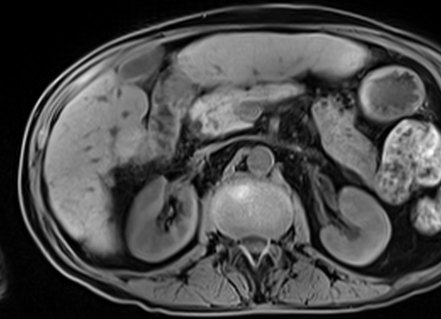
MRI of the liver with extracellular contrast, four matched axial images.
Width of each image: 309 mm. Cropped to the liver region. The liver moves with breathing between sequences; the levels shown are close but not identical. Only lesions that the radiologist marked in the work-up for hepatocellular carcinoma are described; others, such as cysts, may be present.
Image 1 of 4: Pre-contrast T1 with fat suppression. A lesion of 26 mm in segment 3 has low signal on pre-contrast T1.
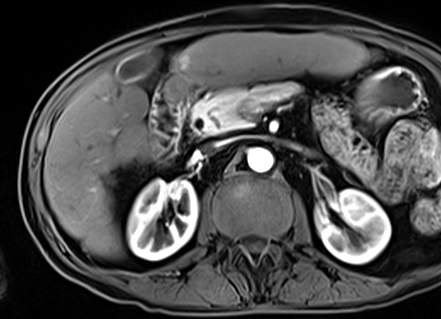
Image 2 of 4: Arterial phase T1 with fat suppression. The 26 mm lesion in segment 3 shows faint arterial phase hyperenhancement.
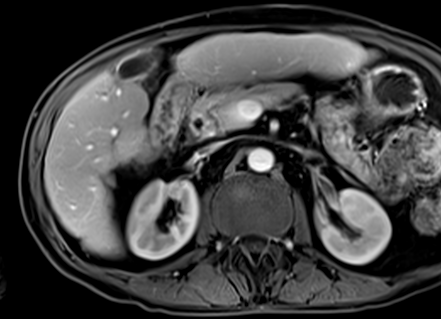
Image 3 of 4: Portal venous phase T1 with fat suppression. The 26 mm lesion in segment 3 washes out in the portal venous phase.
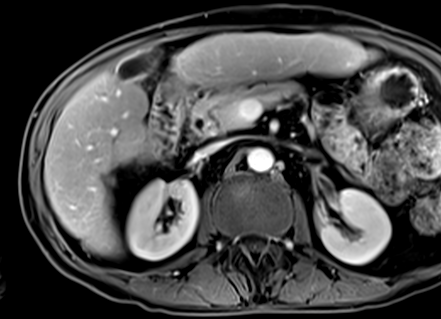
Image 4 of 4: Delayed phase T1 with fat suppression. The 26 mm lesion in segment 3 washes out in the delayed phase.
An enhancing capsule was recorded for this lesion. It is cut away from its widest part on these views. LI-RADS LR-5. Biopsy: poorly differentiated hepatocellular carcinoma. Another marked finding is a lesion of 12 mm in segment 3 (LR-4, presumed dysplastic nodule).